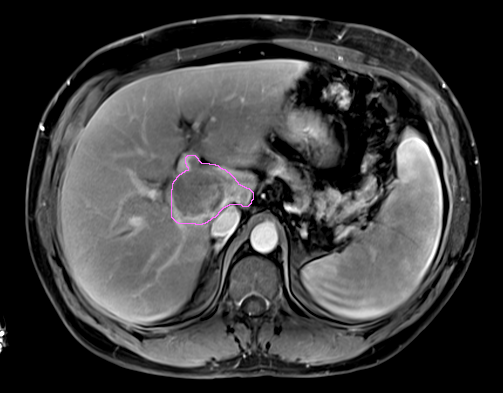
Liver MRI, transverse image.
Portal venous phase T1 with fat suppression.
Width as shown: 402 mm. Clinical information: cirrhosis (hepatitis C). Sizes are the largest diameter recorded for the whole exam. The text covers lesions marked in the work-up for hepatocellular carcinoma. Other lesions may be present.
A mass of 7.0 cm in segment I is seen. It washes out in the portal venous phase and is bordered by an enhancing capsule.
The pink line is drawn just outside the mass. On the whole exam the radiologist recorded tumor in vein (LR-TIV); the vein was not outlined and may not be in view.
Recorded as hepatocellular carcinoma.